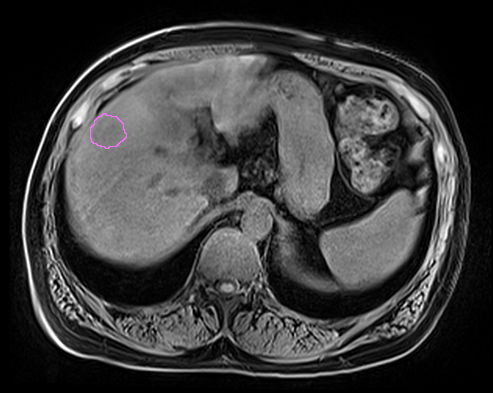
MRI of the liver, transverse image.
Unenhanced T1 fat-sat.
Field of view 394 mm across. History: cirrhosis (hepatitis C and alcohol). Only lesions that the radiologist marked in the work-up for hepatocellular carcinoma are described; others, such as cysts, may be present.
Description: There is a 35 mm observation in segment 8. It is about isointense to the liver on pre-contrast T1. It is cut away from its widest part here.
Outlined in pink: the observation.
IMPRESSION: With all sequences, the radiologist's category is LI-RADS category LR-5 (definitely HCC). Tissue diagnosis: well differentiated HCC.